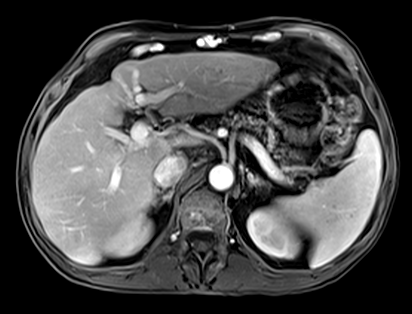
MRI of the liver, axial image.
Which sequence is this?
Fat-suppressed T1, portal venous phase.
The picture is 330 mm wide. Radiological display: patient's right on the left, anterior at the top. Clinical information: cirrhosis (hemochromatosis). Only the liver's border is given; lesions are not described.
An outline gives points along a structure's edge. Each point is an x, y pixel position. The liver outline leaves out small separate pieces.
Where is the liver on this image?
Liver outline: (200, 53) (225, 53) (228, 55) (269, 58) (276, 65) (276, 68) (275, 71) (254, 92) (252, 92) (248, 98) (245, 98) (230, 107) (224, 107) (213, 114) (198, 114) (193, 117) (173, 117) (166, 120) (164, 125) (174, 135) (175, 142) (180, 150) (171, 153) (158, 167) (157, 178) (161, 189) (165, 193) (159, 205) (146, 218) (123, 230) (98, 264) (77, 263) (56, 244) (44, 230) (44, 227) (32, 206) (31, 162) (41, 138) (60, 113) (83, 98) (91, 90) (110, 81) (114, 77) (114, 70) (117, 65) (137, 63) (160, 56) (198, 55).